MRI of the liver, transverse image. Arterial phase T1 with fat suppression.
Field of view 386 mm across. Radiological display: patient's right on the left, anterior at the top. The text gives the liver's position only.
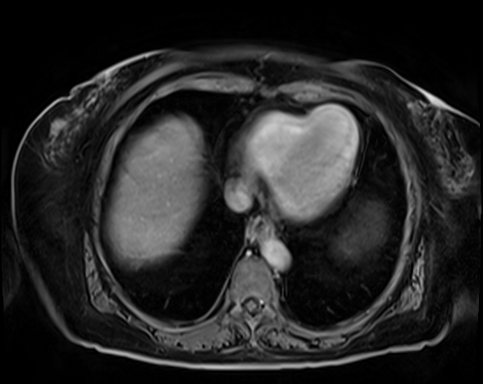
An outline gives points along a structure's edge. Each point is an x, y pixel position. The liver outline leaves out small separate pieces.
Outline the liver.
The liver's border passes through 167,118 187,119 198,128 200,144 203,149 199,200 192,221 173,253 160,264 141,270 133,270 117,257 110,239 111,211 114,193 127,160 134,148 146,134 159,126. Another part of it: 370,201 377,204 381,212 381,228 376,239 372,243 370,243 360,231 350,225.